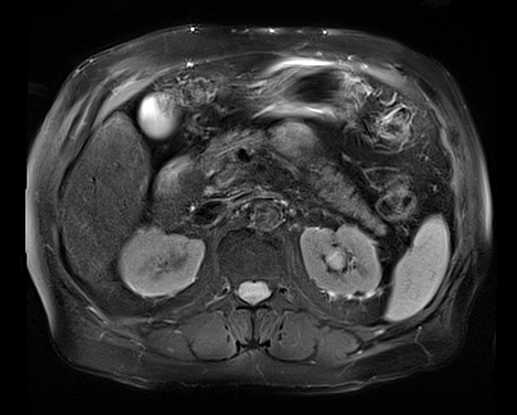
MRI abdomen, liver protocol, axial slice.
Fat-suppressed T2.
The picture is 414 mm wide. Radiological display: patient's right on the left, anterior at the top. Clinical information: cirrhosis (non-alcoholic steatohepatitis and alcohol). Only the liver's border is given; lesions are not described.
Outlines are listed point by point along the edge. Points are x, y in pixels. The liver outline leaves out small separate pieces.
Liver outline: 117,117 123,117 128,122 140,143 140,147 143,149 143,154 146,159 146,177 143,182 142,194 137,211 134,215 134,221 128,232 113,251 105,273 103,273 98,270 84,269 74,259 65,229 65,194 66,188 74,171 86,151 94,142 98,132 111,120.